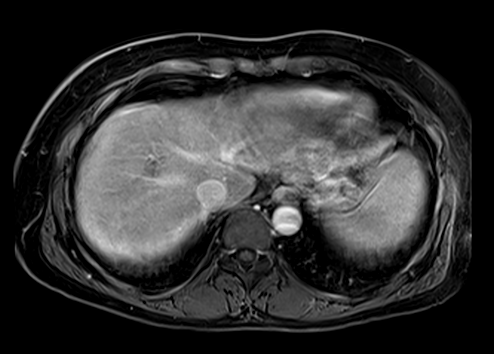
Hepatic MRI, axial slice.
Fat-suppressed T1, delayed phase.
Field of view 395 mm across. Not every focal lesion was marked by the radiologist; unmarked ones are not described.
Findings: There is a 3.7 cm observation in segment II. It is about isointense to the liver in the delayed phase and shows no capsule. The radiologist also recorded washout in the delayed phase, which is at most subtle on this image.